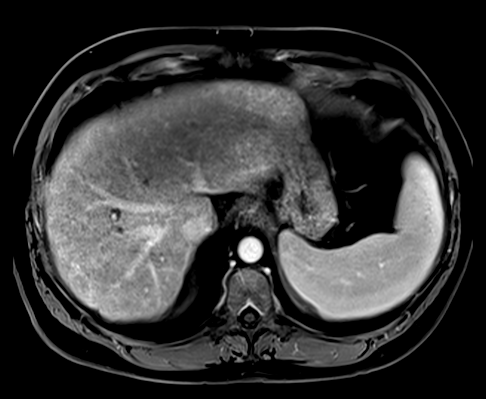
Liver MRI, axial image.
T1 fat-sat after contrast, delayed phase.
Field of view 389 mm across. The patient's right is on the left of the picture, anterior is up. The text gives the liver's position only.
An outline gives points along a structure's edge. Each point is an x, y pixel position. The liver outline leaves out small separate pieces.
Liver outline: 168,81 252,81 255,83 282,83 301,102 306,110 306,132 273,180 264,189 258,192 249,193 211,193 212,203 220,217 220,227 217,233 207,238 203,238 197,242 192,249 190,272 187,275 183,288 175,299 168,315 159,327 130,327 126,324 120,324 94,316 72,294 71,288 50,254 49,242 44,230 43,219 44,184 46,182 46,175 49,167 60,149 60,146 69,135 91,122 98,120 102,116 105,116 121,104 124,104 134,96 143,93 150,87.